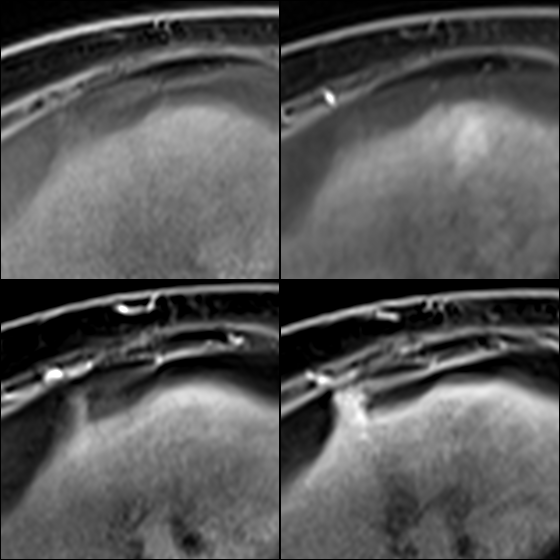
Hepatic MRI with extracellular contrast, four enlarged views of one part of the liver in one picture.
Tiles from left to right. Upper row: pre-contrast T1; arterial phase. Lower row: portal venous phase; delayed phase.
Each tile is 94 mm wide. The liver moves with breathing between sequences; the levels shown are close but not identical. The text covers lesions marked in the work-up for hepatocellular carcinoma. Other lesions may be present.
This image shows a lesion of 1.8 cm in segment III. It is hyperenhancing in the arterial phase. It is about isointense to the liver in the portal venous phase and has no enhancing capsule. It is partly darker than the liver in the delayed phase (subtle washout). It is not visible on pre-contrast T1.
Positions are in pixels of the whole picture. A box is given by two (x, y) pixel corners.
On the delayed phase tile, the lesion lies within (454, 405)-(485, 443). Major LI-RADS features recorded: arterial phase hyperenhancement and washout. LR-5 (definitely HCC). Diagnosed as hepatocellular carcinoma on imaging.